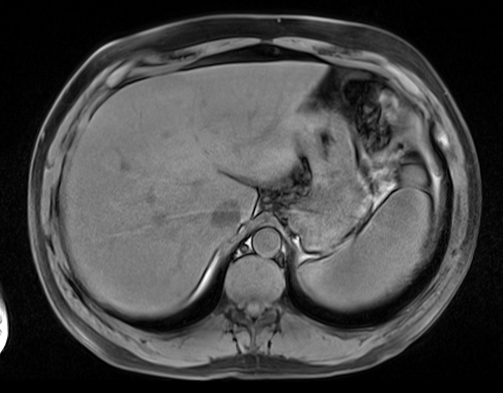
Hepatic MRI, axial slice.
Unenhanced T1 fat-sat.
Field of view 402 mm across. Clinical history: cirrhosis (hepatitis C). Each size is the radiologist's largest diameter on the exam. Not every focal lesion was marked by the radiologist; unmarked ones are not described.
Description: There is a 2.2 cm segment VIII lesion. It is about isointense to the liver on pre-contrast T1.
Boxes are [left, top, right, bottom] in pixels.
The lesion lies within [104, 151, 119, 172].